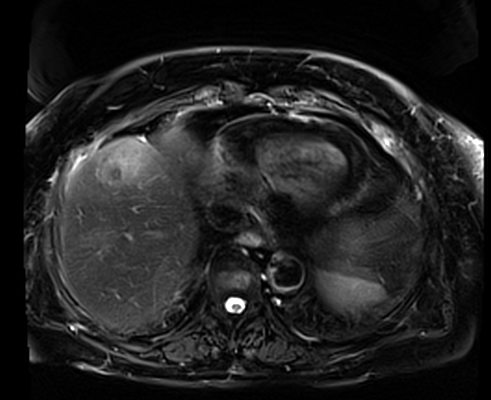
Hepatic MRI, axial slice.
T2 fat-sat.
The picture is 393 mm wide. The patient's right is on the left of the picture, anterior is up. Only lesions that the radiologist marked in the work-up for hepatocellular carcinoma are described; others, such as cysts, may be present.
A lesion of 57 mm in segment VIII is seen. It has high signal on T2. On the whole exam it was read as LI-RADS LR-5. Diagnosed as hepatocellular carcinoma on imaging.